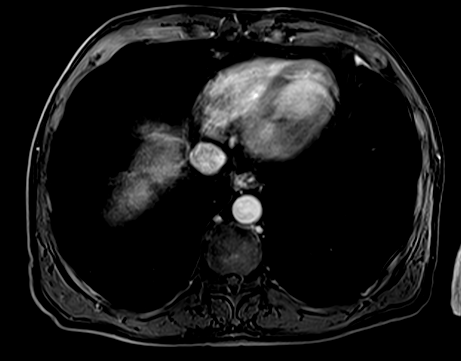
Liver MRI, axial image.
Fat-suppressed T1, portal venous phase.
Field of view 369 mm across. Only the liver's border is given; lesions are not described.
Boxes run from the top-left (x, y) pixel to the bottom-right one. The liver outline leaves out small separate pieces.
Bounding box of the liver: (108, 127) to (187, 223).